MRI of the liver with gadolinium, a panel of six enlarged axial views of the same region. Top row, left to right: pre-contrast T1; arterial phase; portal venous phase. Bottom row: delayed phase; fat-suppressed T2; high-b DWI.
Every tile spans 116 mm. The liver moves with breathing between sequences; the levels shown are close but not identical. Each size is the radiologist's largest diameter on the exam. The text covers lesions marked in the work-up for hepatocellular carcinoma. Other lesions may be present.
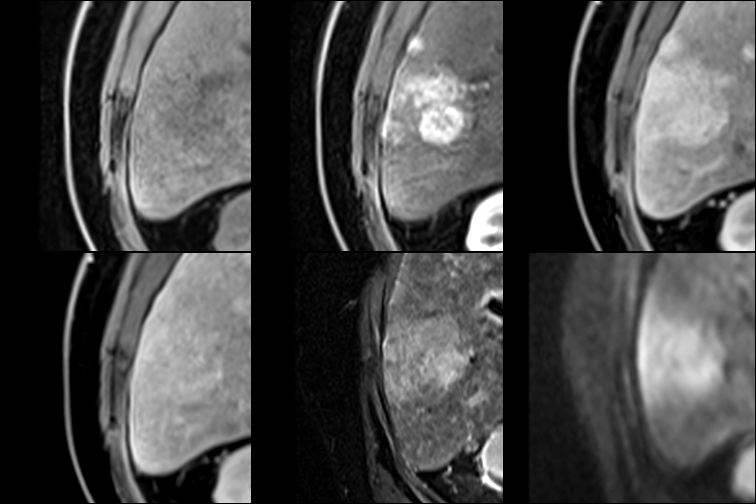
Findings: This image shows a mass of 63 mm in segments V, VI, VII and VIII. It is hyperenhancing in the arterial phase. It remains hyperintense to the liver in the portal venous phase without washout and has no enhancing capsule. It stays brighter than the liver in the delayed phase (no washout). It is hyperintense on T2. It has high signal on high b-value diffusion. It cannot be told from the liver on pre-contrast T1.
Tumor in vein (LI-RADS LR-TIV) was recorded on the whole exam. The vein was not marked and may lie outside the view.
Summary: Mass of 63 mm in segments V, VI, VII and VIII. Further features on the exam: mosaic architecture. Biopsy showed hepatocellular carcinoma.